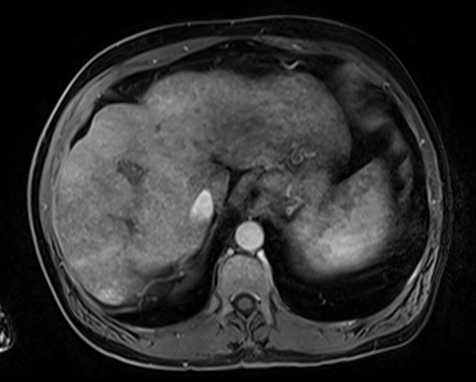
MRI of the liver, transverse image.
Arterial phase T1 with fat suppression.
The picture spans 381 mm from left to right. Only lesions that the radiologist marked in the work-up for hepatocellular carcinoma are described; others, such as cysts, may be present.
- Findings: Lesion of 15 mm in segment 8. It is brighter than the liver in the arterial phase. It is cut away from its widest part here. There is a lesion of 28 mm in segment 8. It is brighter than the liver in the arterial phase.